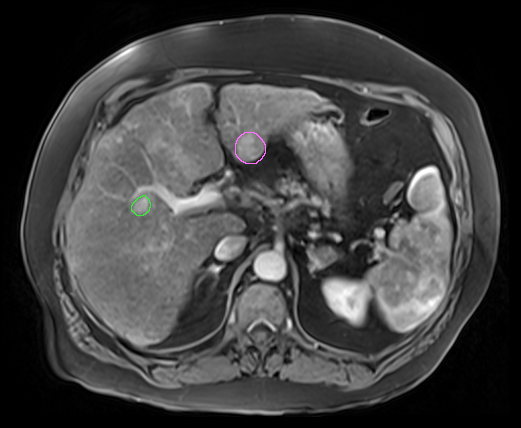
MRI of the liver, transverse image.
Arterial phase T1 with fat suppression.
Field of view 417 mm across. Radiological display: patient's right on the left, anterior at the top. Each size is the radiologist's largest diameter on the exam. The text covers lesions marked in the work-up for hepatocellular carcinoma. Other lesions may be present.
Description: 14 mm nodule in segment V. It shows arterial phase hyperenhancement. This image shows a 25 mm nodule in segment III. It is hyperintense in the arterial phase.
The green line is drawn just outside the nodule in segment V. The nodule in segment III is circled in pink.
Impression: Whole exam. The nodule in segment V: LR-5, HCC by imaging. The nodule in segment III: LR-5, HCC by imaging.